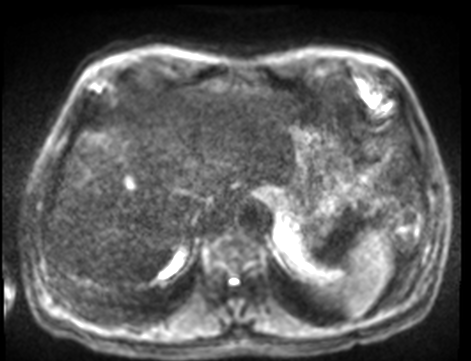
MRI of the liver, transverse image.
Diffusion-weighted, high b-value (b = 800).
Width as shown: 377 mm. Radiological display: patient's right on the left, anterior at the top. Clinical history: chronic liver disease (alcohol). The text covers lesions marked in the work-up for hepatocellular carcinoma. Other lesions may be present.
Impression: No HCC was found on this exam.